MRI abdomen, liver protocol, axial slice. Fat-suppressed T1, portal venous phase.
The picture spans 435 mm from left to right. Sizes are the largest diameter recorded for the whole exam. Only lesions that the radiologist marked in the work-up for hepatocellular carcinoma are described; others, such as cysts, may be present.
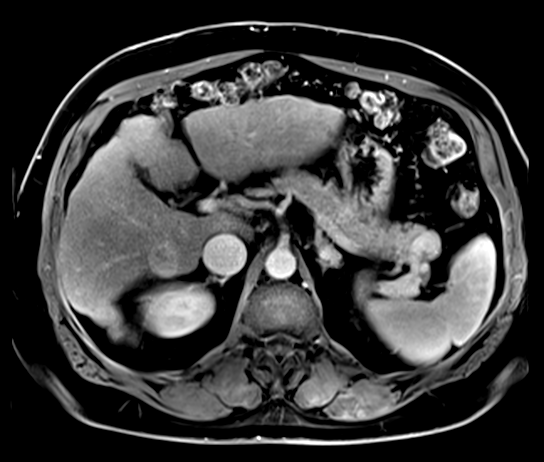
Reading: There is an observation of 32 mm in segment VI. It stays brighter than the liver in the portal venous phase (no washout) and has a non-enhancing capsule.
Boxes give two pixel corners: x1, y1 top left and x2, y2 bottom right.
The observation lies within x1=148 y1=242 x2=179 y2=278.
Impression: Reading of the full exam: LI-RADS LR-5. Diagnosed as hepatocellular carcinoma on imaging.